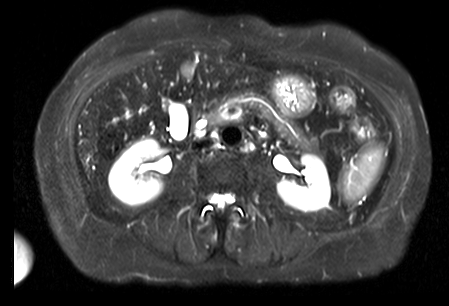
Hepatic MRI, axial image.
T2 with fat suppression.
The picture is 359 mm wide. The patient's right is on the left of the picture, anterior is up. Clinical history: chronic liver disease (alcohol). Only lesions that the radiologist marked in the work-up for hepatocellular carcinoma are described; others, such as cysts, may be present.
- Findings: A 1.4 cm observation in segment IV is seen. It is brighter than the liver on T2.
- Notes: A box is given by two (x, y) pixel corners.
- Position: Bounding box of the observation: (181, 61)-(192, 76).
- Impression: With all sequences, the radiologist's category is LR-5, definitely HCC. Biopsy showed well differentiated hepatocellular carcinoma.